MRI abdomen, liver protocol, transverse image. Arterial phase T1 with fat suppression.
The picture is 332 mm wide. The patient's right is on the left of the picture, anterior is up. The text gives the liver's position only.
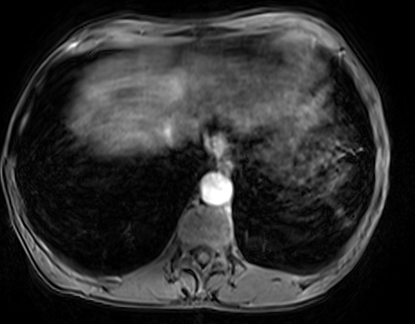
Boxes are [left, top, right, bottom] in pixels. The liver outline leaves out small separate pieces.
Bounding box of the liver: [77, 57, 270, 149].